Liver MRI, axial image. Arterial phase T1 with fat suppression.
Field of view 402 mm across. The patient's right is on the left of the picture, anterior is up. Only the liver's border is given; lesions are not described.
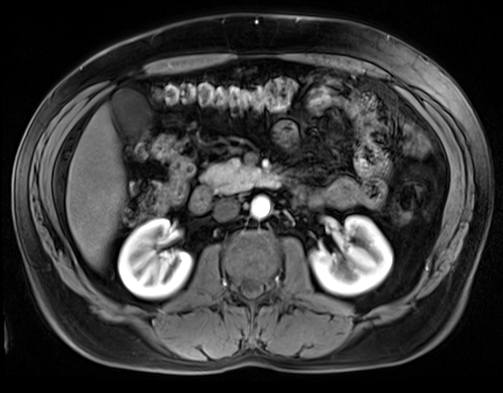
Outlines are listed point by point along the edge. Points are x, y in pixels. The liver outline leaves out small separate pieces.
The outline of the liver runs through 105,106 109,111 110,130 115,138 117,160 122,172 122,197 116,209 116,227 106,244 103,266 102,268 97,268 91,263 80,248 76,234 71,226 69,217 69,187 70,171 75,160 78,147 93,120.